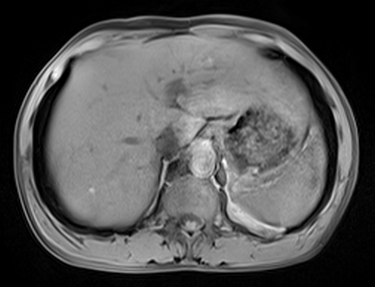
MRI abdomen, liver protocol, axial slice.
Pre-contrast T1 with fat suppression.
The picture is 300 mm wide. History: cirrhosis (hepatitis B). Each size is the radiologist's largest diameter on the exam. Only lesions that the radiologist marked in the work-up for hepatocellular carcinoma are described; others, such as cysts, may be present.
- Findings: 10 mm nodule in segment 7. It has high signal on pre-contrast T1. It is cut away from its widest part here.
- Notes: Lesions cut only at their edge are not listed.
- Impression: With all sequences, the radiologist's category is LR-5 (definitely HCC). Diagnosed as hepatocellular carcinoma on imaging.